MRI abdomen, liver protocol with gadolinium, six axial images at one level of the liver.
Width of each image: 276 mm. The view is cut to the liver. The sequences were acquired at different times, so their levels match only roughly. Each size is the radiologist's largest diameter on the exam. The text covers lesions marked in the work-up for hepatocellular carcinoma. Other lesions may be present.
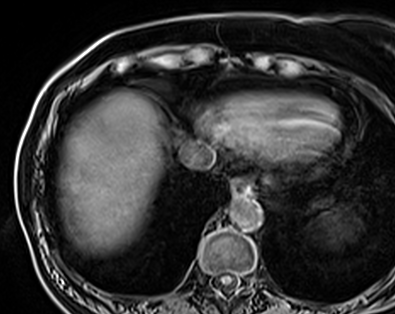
Image 1 of 6: Fat-suppressed T1 before contrast.
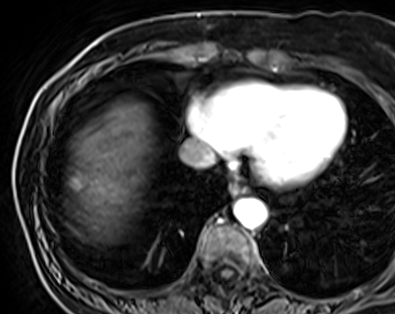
Image 2 of 6: Arterial phase, first of three in one breath-hold.
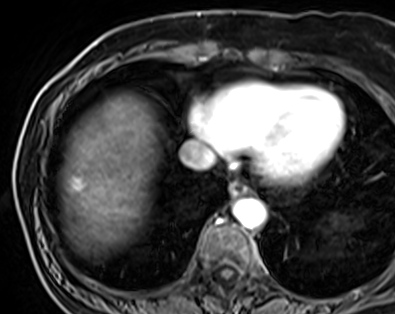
Image 3 of 6: Arterial phase, second of three in one breath-hold.
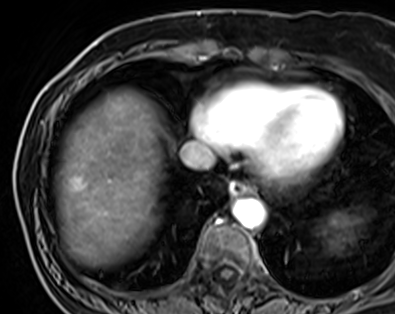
Image 4 of 6: Arterial phase, third of three in one breath-hold. A 14 mm observation in segment 7 shows arterial phase hyperenhancement.
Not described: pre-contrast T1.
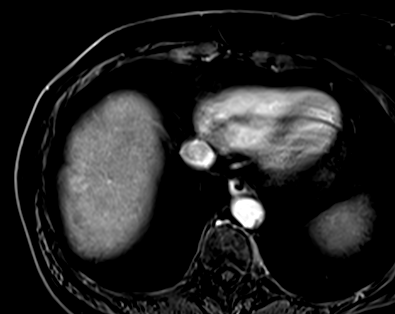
Image 5 of 6: Fat-suppressed T1, portal venous phase. The observation has nearly the same signal as the liver in the portal venous phase and is bordered by an enhancing capsule.
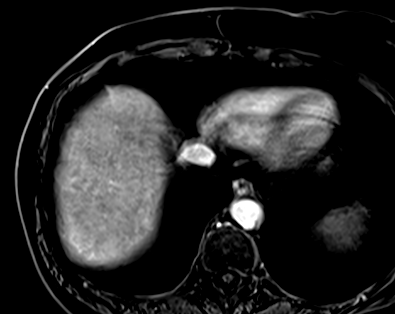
Image 6 of 6: Fat-suppressed T1, delayed phase. The observation shows subtle washout in the delayed phase and is bordered by an enhancing capsule.
- Impression: Observation of 14 mm in segment 7. Major LI-RADS features recorded: arterial phase hyperenhancement, washout and an enhancing capsule. LR-5, definitely HCC. HCC by imaging criteria.